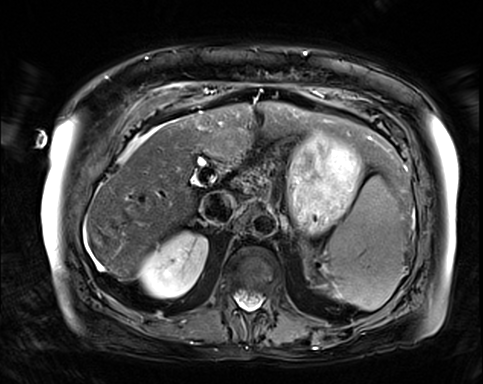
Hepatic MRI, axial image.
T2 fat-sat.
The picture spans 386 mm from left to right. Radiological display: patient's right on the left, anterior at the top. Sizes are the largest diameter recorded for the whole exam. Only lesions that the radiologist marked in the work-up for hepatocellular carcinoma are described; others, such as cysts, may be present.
Description: There is a lesion of 44 mm in segment 4. It is about isointense to the liver on T2.
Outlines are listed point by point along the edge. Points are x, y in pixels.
Outline of the lesion: 227,127 243,129 248,138 247,147 235,154 233,158 219,158 207,154 205,147 208,141.
IMPRESSION: With all sequences, the radiologist's category is LI-RADS LR-5. Diagnosed as hepatocellular carcinoma on imaging.